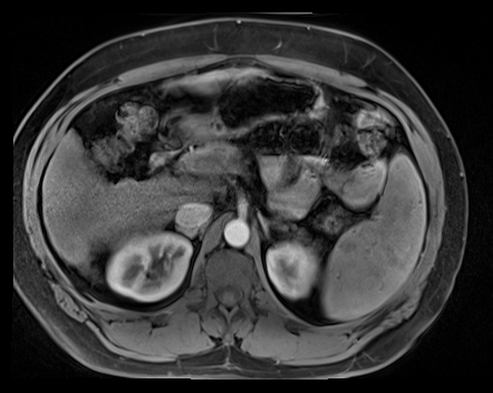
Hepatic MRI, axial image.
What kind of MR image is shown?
T1 fat-sat after contrast, arterial phase.
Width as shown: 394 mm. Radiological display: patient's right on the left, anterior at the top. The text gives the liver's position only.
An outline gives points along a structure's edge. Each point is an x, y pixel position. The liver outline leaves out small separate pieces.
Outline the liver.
The liver's border passes through 71,128 77,141 78,149 84,165 90,172 106,178 196,176 206,182 210,189 212,202 210,204 181,204 172,212 167,220 151,226 130,226 116,235 112,241 102,249 94,251 85,257 73,260 64,256 51,240 42,223 41,179 50,165 51,158. A separate part of the liver in this plane: 233,68 235,68 234,78 229,89 223,93 205,93 198,89 176,83 179,80 215,74.